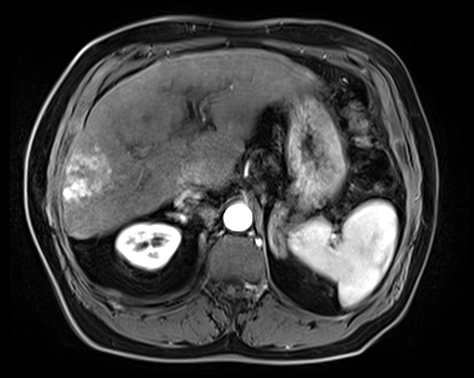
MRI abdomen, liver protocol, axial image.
T1 fat-sat after contrast, arterial phase.
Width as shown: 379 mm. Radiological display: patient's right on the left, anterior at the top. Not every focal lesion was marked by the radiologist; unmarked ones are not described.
Findings: Observation of 6.3 cm in segments V, VI, VII and VIII. It enhances more than the liver in the arterial phase.
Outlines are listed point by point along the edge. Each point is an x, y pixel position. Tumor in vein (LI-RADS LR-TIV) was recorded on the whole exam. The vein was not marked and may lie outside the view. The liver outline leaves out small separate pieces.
Conclusion: Biopsy: hepatocellular carcinoma.
Liver outline: (227, 53) (253, 53) (255, 55) (270, 56) (272, 58) (280, 59) (307, 74) (312, 79) (313, 86) (299, 91) (293, 91) (272, 103) (264, 104) (255, 113) (248, 131) (242, 132) (239, 135) (239, 150) (230, 157) (226, 176) (218, 186) (208, 183) (205, 180) (190, 180) (181, 189) (172, 193) (166, 201) (161, 201) (157, 205) (126, 215) (108, 226) (89, 230) (87, 232) (74, 233) (68, 226) (65, 218) (65, 206) (63, 204) (65, 202) (65, 190) (68, 184) (72, 158) (77, 150) (78, 144) (86, 132) (90, 120) (99, 107) (126, 81) (142, 74) (145, 71) (159, 67) (168, 62) (188, 61) (190, 59) (201, 58) (203, 56) (225, 55).